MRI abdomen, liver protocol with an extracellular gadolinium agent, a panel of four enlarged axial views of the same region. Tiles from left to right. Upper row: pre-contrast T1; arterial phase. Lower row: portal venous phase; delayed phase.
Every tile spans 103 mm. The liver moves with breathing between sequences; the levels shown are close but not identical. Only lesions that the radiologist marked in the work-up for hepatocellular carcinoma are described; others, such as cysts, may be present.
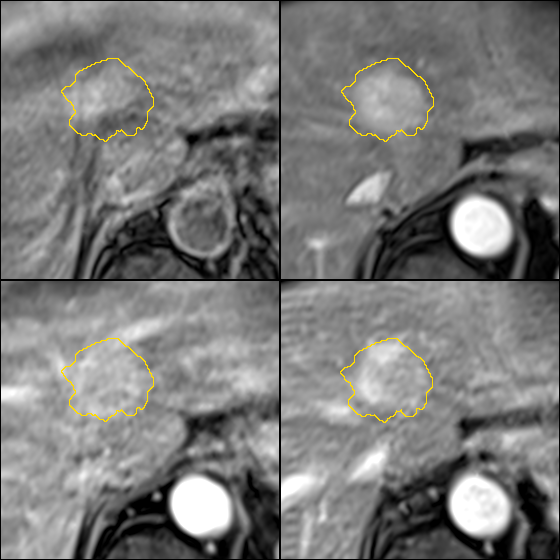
A lesion in segments 2 and 4 is seen. It is brighter than the liver on pre-contrast T1. It enhances more than the liver in the arterial phase. It is brighter than the liver in the portal venous phase. It is brighter than the liver in the delayed phase. The radiologist also recorded an enhancing capsule. Washout was recorded for this lesion but is not obvious on these views.
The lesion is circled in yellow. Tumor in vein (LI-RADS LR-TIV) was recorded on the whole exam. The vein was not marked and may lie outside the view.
Biopsy showed well differentiated hepatocellular carcinoma.